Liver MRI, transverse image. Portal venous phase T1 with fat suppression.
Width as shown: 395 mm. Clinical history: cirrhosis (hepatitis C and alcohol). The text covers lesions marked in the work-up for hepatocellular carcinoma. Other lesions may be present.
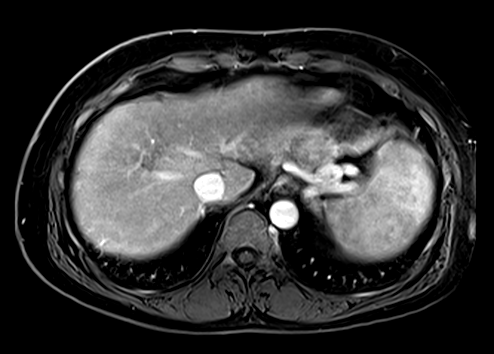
Findings: A 37 mm segment II mass is seen. It is brighter than the liver in the portal venous phase and has no enhancing capsule. The radiologist also recorded washout in the portal venous phase, which is hard to see on this image.
IMPRESSION: On the whole exam it was read as LR-5 (definitely HCC). HCC by imaging criteria.